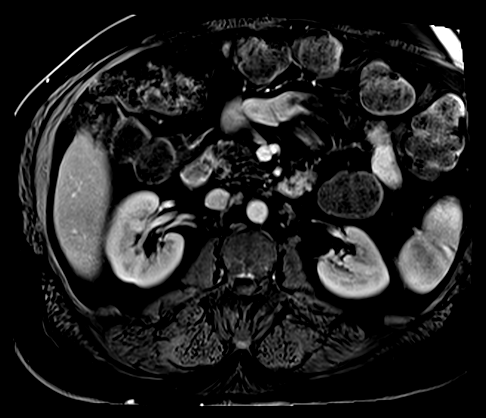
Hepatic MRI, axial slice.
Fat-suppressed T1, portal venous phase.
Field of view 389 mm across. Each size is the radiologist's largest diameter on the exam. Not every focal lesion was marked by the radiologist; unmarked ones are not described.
No hepatocellular carcinoma was diagnosed in this patient. No cirrhosis was recorded.
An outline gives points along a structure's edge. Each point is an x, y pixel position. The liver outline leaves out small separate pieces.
The outline of the liver runs through (80, 139) (86, 139) (86, 141) (99, 154) (108, 176) (107, 203) (102, 215) (98, 236) (98, 266) (92, 275) (83, 275) (69, 261) (68, 255) (60, 240) (59, 229) (57, 226) (57, 188) (59, 185) (60, 170) (74, 142).